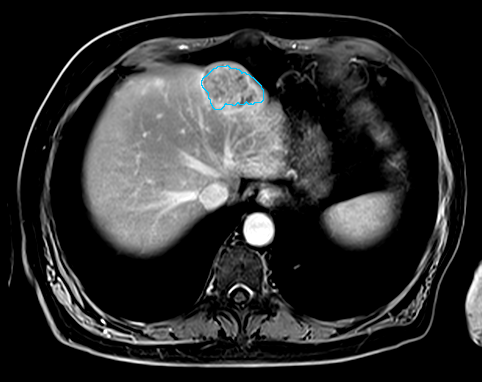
Liver MRI, axial slice.
Delayed phase T1 with fat suppression.
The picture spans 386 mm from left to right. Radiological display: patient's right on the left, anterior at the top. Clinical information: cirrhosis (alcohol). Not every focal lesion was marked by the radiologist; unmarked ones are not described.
Findings: A 6.2 cm observation in segments 2 and 3 is seen. It washes out in the delayed phase. This slice passes off its center. An enhancing capsule in the delayed phase was recorded for this lesion.
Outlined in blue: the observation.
IMPRESSION: Reading of the full exam: LI-RADS LR-5. HCC by imaging criteria.